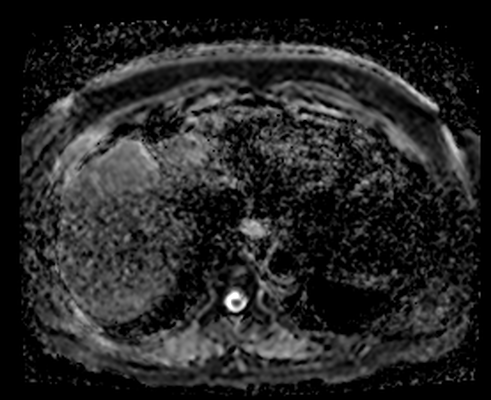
MRI of the liver, axial image.
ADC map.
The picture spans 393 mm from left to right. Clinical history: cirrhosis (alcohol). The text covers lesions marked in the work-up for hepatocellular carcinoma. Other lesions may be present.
Findings: Observation of 57 mm in segment 8. It has a higher ADC than the liver.
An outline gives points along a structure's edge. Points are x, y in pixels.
The outline of the observation runs through 126,140 141,143 141,147 145,153 157,163 157,180 151,186 143,186 139,190 119,189 107,181 103,173 103,157.